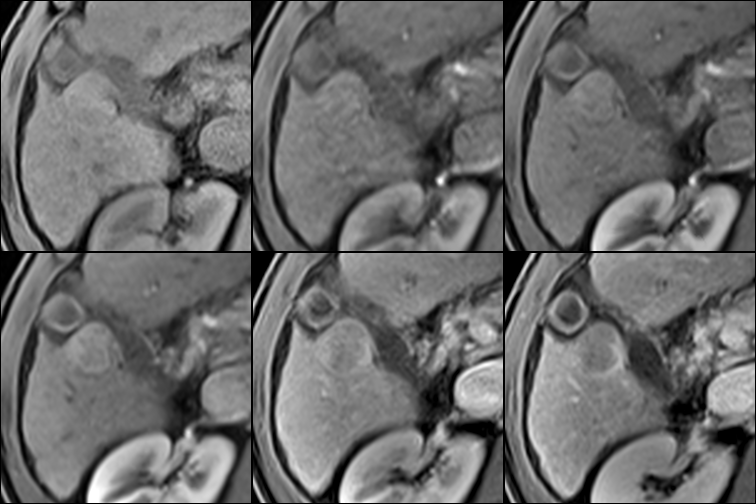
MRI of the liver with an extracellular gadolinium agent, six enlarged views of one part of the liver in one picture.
Top row, left to right: pre-contrast T1; first of three arterial acquisitions; arterial phase, second of three in one breath-hold. Bottom row: third of three arterial acquisitions; portal venous phase; delayed phase.
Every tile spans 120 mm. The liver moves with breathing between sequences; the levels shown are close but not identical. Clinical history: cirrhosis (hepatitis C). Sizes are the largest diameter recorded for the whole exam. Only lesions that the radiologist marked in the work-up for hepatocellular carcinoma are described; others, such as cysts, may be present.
Reading: This image shows a 2.9 cm segment 5 observation. It has nearly the same signal as the liver on pre-contrast T1. It is hyperenhancing in the arterial phase. It is partly darker than the liver in the portal venous phase (subtle washout) and has an enhancing capsule. It is darker than the liver in the delayed phase (washout).
Impression: 2.9 cm segment 5 observation. LR-5 (definitely HCC). Tissue diagnosis: well differentiated HCC.